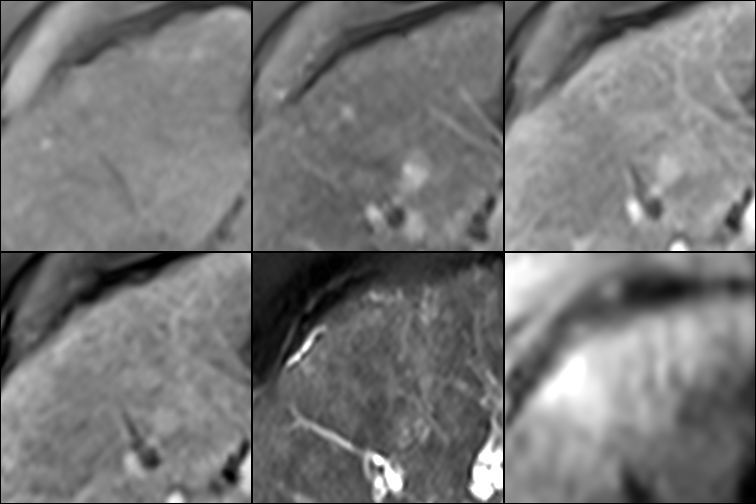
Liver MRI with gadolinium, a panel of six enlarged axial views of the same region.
Tiles from left to right. Upper row: pre-contrast T1; arterial phase; portal venous phase. Lower row: delayed phase; fat-suppressed T2; high-b DWI.
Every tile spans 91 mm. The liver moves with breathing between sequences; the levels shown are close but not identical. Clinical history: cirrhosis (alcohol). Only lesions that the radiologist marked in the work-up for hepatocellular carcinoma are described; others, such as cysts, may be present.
- Findings: This image shows a 15 mm lesion in segment IV. It is hyperenhancing in the arterial phase. It remains hyperintense to the liver in the portal venous phase without washout and shows no capsule. It is brighter than the liver in the delayed phase. It cannot be told from the liver on pre-contrast T1 or on high b-value diffusion. Washout in the delayed phase was recorded for this lesion but is not obvious on these views. It is cut away from its widest part on these views.
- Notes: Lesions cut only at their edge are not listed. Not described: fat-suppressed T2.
- Impression: 15 mm segment IV lesion. Major LI-RADS features recorded: arterial phase hyperenhancement and washout. LI-RADS LR-4. The major features alone would give LR-5; the radiologist chose one step lower. Recorded as a presumed dysplastic nodule; not diagnosed as HCC.